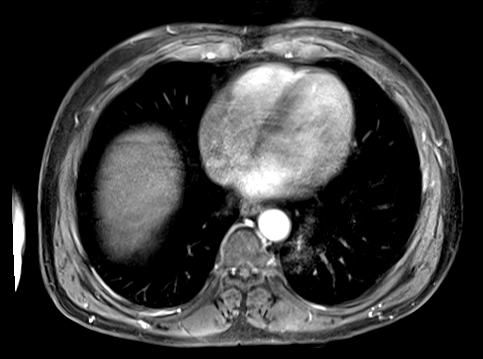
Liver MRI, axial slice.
Fat-suppressed T1, portal venous phase.
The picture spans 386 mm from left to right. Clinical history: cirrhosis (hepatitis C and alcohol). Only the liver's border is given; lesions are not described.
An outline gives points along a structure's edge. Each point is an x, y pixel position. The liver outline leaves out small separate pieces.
Liver outline: 133,131 161,132 170,142 171,147 174,150 180,164 181,175 176,207 166,216 148,245 140,253 134,256 123,256 109,250 103,242 98,221 98,196 101,182 101,169 106,153 119,137.